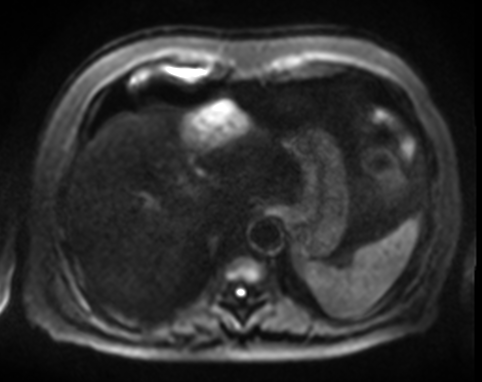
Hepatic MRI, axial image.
Diffusion-weighted, high b-value (b = 600 s/mm²).
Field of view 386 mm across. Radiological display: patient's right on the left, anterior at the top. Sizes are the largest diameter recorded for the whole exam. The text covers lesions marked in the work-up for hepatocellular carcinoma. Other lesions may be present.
{"findings": "This image shows a 6.2 cm observation in segments II and III. It is markedly hyperintense on high b-value diffusion.",
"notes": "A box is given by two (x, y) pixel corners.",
"position": "The observation lies within (180, 99)-(248, 154)."}